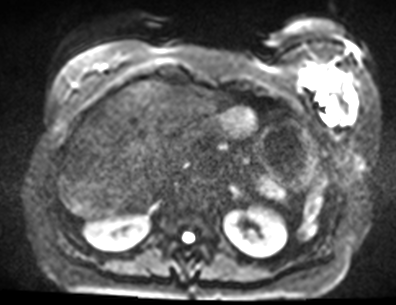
MRI abdomen, liver protocol, transverse image.
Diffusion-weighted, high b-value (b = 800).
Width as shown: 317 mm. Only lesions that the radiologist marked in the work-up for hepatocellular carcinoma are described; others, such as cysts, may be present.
Description: There is a lesion of 32 mm in the liver. It has high signal on high b-value diffusion.
Impression: With all sequences, the radiologist's category is LI-RADS category LR-5 (definitely HCC). Biopsy: moderately differentiated hepatocellular carcinoma.